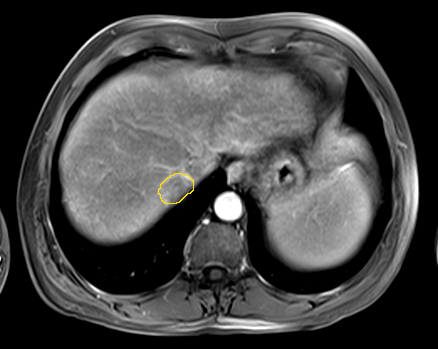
MRI of the liver, axial image.
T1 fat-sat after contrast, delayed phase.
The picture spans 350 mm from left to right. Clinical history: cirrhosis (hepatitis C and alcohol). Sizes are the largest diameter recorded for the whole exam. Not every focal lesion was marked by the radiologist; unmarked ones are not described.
A 3.2 cm segment VII lesion is seen. It shows subtle washout in the delayed phase and is bordered by an enhancing capsule. This slice passes off its center.
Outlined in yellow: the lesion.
Reading of the full exam: LI-RADS category LR-5 (definitely HCC). Tissue diagnosis: moderately differentiated HCC.